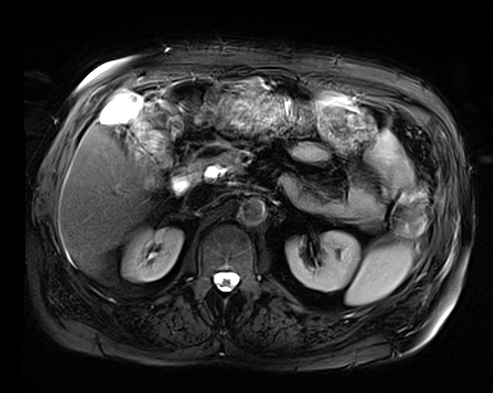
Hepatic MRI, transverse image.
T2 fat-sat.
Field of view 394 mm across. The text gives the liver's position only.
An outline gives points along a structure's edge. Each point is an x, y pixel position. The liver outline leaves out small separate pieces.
The outline of the liver runs through 93,129 113,138 116,141 124,157 136,172 143,191 149,197 149,210 143,218 133,225 124,235 122,240 105,254 102,260 102,272 98,276 88,271 68,252 60,224 60,207 67,179 70,176 70,171 73,167 79,149.